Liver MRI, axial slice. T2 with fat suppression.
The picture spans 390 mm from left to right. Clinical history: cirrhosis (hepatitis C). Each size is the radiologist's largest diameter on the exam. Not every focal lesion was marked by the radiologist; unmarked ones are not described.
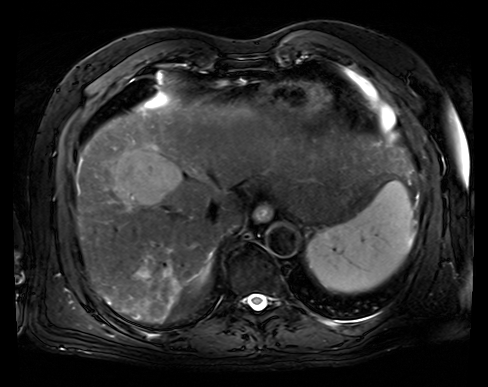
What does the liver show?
This image shows a 70 mm segment 8 mass. It is mildly hyperintense on T2.
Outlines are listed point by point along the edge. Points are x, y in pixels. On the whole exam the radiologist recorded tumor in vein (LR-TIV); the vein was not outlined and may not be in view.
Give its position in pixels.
Outline of the mass: (129, 154) (161, 156) (176, 166) (180, 174) (178, 183) (154, 203) (138, 205) (124, 202) (114, 190) (115, 164).
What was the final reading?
Recorded as hepatocellular carcinoma.